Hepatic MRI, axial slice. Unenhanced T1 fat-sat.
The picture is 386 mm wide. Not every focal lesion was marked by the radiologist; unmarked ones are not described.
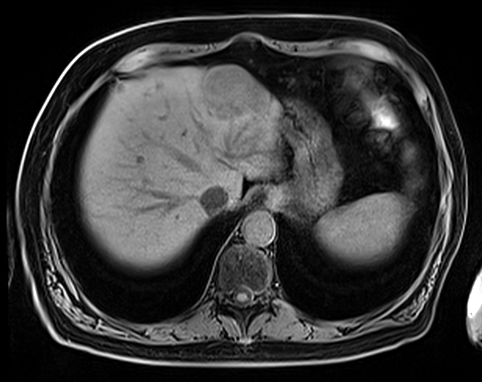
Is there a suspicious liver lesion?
A 6.2 cm mass in segments II and III is seen. It has low signal on pre-contrast T1.
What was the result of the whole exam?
Reading of the full exam: LI-RADS LR-5. Diagnosed as hepatocellular carcinoma on imaging.